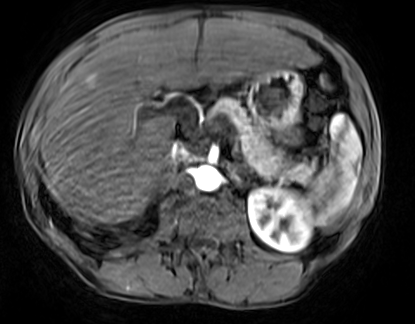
Hepatic MRI, axial image.
Arterial phase T1 with fat suppression.
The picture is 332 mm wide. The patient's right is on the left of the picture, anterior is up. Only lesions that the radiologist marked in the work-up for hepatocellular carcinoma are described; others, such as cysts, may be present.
Description: This image shows a 22 mm lesion in segment 5. It is hyperenhancing in the arterial phase. It is cut away from its widest part here.